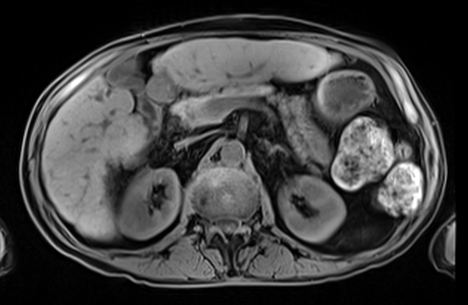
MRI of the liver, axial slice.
Fat-suppressed T1 before contrast.
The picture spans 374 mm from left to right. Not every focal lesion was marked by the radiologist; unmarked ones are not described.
Reading: 26 mm lesion in segment 3. It can be seen on pre-contrast T1.
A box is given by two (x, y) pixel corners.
Bounding box of the lesion: (145, 80)-(177, 110).
Impression: Reading of the full exam: LR-5 (definitely HCC). Biopsy: poorly differentiated hepatocellular carcinoma.